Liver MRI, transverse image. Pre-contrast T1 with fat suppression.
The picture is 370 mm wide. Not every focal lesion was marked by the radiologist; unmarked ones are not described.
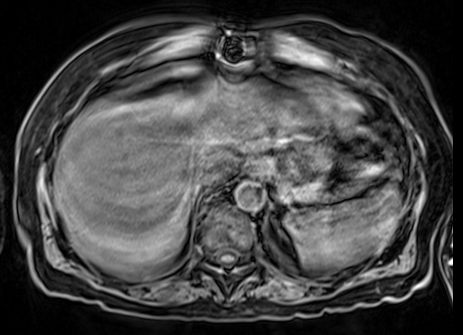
An observation in segments 2 and 4 is seen. It is hyperintense on pre-contrast T1. It is cut away from its widest part here.
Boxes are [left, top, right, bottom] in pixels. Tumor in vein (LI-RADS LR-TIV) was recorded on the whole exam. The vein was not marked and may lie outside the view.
The observation lies within [189, 126, 223, 157]. Biopsy: well differentiated hepatocellular carcinoma.